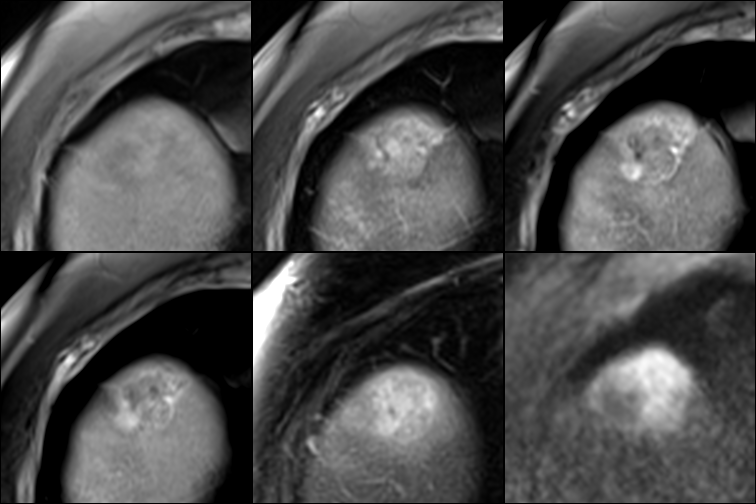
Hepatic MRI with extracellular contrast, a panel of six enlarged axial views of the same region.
Tiles from left to right. Upper row: pre-contrast T1; arterial phase; portal venous phase. Lower row: delayed phase; fat-suppressed T2; high-b DWI.
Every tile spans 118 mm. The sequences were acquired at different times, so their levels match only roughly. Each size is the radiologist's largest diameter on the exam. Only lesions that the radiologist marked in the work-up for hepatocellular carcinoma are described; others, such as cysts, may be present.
{"findings": "A 57 mm lesion in segment 8 is seen. It has nearly the same signal as the liver on pre-contrast T1. It is hyperenhancing in the arterial phase. It is about isointense to the liver in the portal venous phase. It is about isointense to the liver in the delayed phase. It is hyperintense on T2. It is brighter than the liver on high b-value diffusion. The radiologist also recorded an enhancing capsule. Washout was recorded for this lesion and is subtle at most on these views.",
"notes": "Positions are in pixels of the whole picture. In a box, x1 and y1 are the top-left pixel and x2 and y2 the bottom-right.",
"position": "On the fat-suppressed T2 tile, the lesion lies within x1=341 y1=366 x2=435 y2=447. On the portal venous phase tile, the lesion lies within x1=604 y1=109 x2=692 y2=182.", "impression": "Lesion of 57 mm in segment 8. Major features: arterial phase hyperenhancement, washout and an enhancing capsule. Further features on the exam: mosaic architecture and fat in the lesion. LR-5 (definitely HCC). HCC by imaging criteria."}